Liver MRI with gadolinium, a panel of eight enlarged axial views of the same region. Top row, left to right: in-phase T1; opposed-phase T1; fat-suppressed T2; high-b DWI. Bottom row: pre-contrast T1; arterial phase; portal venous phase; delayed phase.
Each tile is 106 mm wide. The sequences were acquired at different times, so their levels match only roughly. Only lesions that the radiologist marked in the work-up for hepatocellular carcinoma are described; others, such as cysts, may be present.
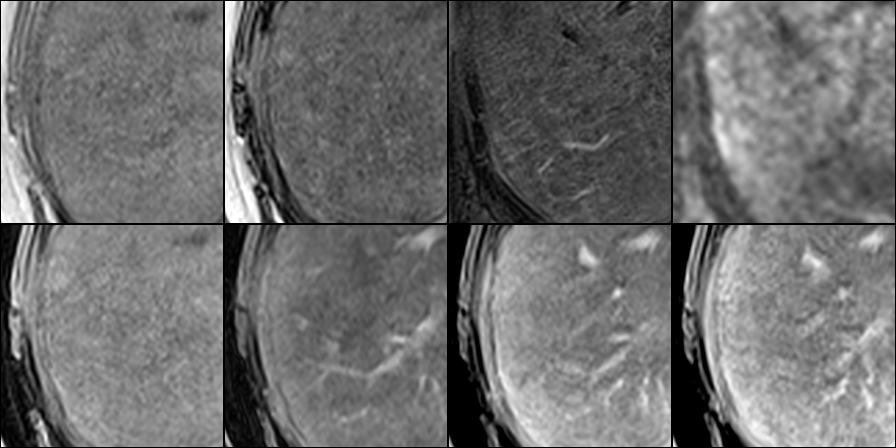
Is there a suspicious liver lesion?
This image shows an observation of 1.2 cm in segment 7. It shows arterial phase hyperenhancement. It has no correlate on T2, on high b-value diffusion, on pre-contrast T1, in the portal venous phase or in the delayed phase. Seen only after contrast and without washout or capsule, it fits nodule-like arterial phase hyperenhancement (NAPH).
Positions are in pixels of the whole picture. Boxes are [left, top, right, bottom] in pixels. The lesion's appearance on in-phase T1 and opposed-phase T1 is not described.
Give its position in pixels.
On the arterial phase tile, the observation lies within [324, 341, 339, 353].
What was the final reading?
Observation of 1.2 cm in segment 7. LR-3 (intermediate probability of malignancy). Recorded as a presumed dysplastic nodule; not diagnosed as HCC.